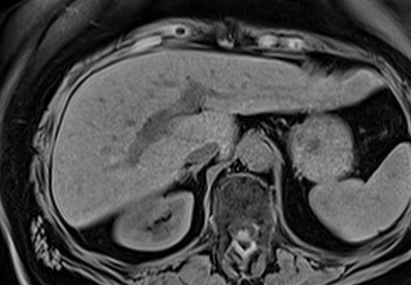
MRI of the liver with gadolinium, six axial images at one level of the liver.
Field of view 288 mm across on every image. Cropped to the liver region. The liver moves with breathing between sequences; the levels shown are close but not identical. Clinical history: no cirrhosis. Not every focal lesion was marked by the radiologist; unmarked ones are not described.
Image 1 of 6: Pre-contrast T1 with fat suppression.
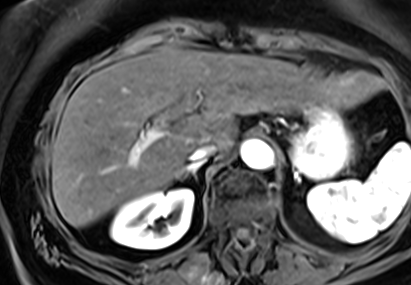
Image 2 of 6: Arterial phase, first of three in one breath-hold.
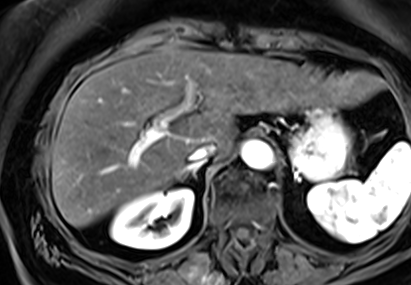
Image 3 of 6: Arterial phase, second of three in one breath-hold.
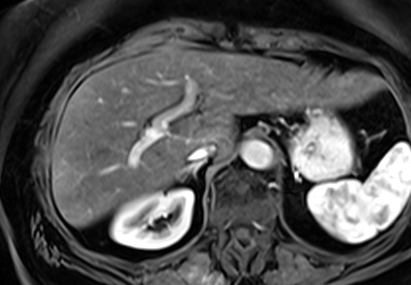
Image 4 of 6: Arterial phase, third of three in one breath-hold.
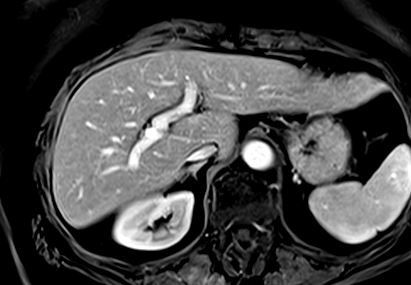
Image 5 of 6: Fat-suppressed T1, portal venous phase.
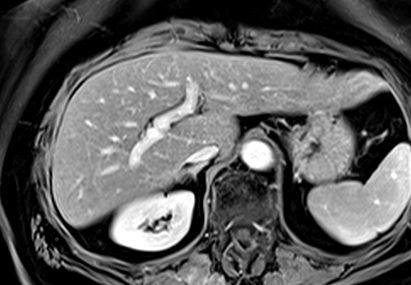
Image 6 of 6: T1 fat-sat after contrast, delayed phase.
Conclusion: No hepatocellular carcinoma was diagnosed in this patient.